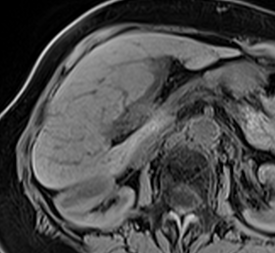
MRI of the liver with gadolinium, four matched axial images.
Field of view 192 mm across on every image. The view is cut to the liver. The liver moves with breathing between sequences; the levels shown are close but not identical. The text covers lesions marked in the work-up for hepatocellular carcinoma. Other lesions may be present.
Image 1: Pre-contrast T1 with fat suppression. A 32 mm observation in the liver is visible on pre-contrast T1.
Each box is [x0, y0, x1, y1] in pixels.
The observation lies within [225, 64, 254, 90].
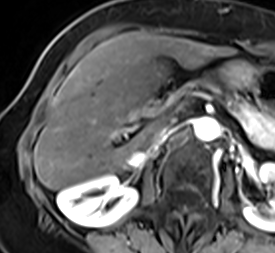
Image 2: T1 fat-sat after contrast, arterial phase. The observation can be seen in the arterial phase. The observation lies within [220, 61, 252, 84].
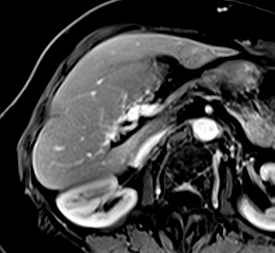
Image 3: T1 fat-sat after contrast, portal venous phase. The observation can be seen in the portal venous phase. Bounding box of the observation: [220, 61, 256, 88].
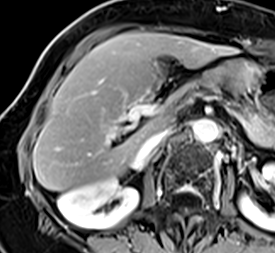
Image 4: T1 fat-sat after contrast, delayed phase. The observation can be seen in the delayed phase. Position of the observation: [221, 59, 257, 92].
Impression: 32 mm observation in the liver. Further features on the exam: fat in the lesion and necrosis. LI-RADS category LR-5 (definitely HCC). Biopsy: moderately differentiated hepatocellular carcinoma.